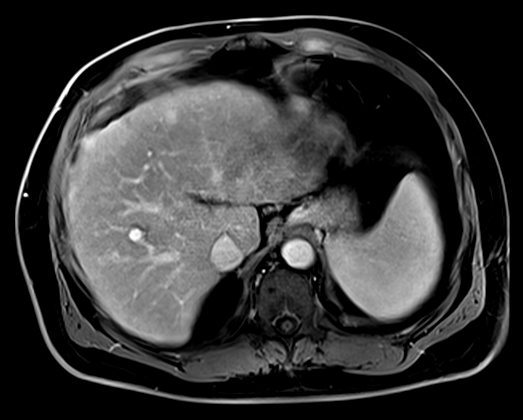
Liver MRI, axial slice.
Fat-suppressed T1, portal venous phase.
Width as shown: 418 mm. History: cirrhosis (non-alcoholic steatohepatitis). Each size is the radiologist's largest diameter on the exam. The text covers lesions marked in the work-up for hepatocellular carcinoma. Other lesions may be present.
Findings: Segment 2 lesion. It stays brighter than the liver in the portal venous phase (no washout) and shows no capsule. This slice passes off its center.
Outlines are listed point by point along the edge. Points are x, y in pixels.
The outline of the lesion runs through 169,112 174,113 174,122 172,124 165,121 165,118.
Summary: Reading of the full exam: LR-4, probably HCC. The radiologist's working diagnosis was a dysplastic nodule.